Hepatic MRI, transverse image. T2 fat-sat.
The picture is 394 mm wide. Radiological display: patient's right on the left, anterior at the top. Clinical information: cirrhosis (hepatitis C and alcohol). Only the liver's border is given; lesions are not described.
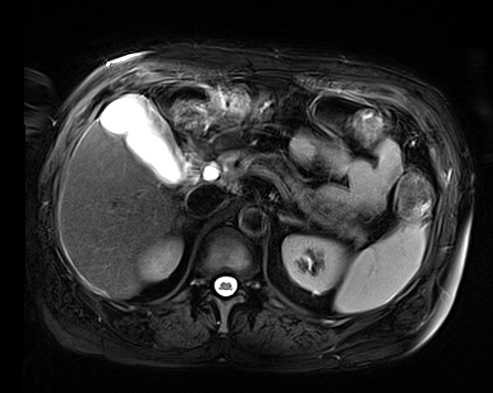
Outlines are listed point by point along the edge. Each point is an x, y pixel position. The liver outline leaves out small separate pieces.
The liver's border passes through 96,123 102,133 113,138 134,161 137,161 145,169 152,182 158,188 161,188 169,194 169,225 157,233 144,238 139,242 134,250 134,272 142,283 143,288 129,294 113,294 94,283 71,257 60,231 60,204 64,194 68,172 80,142.